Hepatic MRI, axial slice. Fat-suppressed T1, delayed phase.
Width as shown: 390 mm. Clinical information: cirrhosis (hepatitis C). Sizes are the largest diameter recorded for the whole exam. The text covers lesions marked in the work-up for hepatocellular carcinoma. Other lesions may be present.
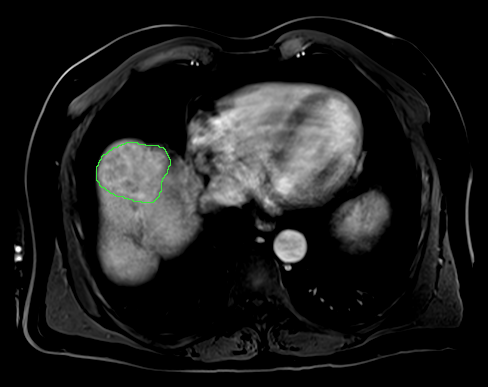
{"findings": "70 mm segment 8 mass. It has nearly the same signal as the liver in the delayed phase. The radiologist also recorded an enhancing capsule in the delayed phase. Washout in the delayed phase was recorded for this lesion and is subtle at most on this image.",
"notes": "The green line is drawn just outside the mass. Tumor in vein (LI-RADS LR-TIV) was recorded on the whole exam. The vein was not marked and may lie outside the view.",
"impression": "Recorded diagnosis: HCC."}